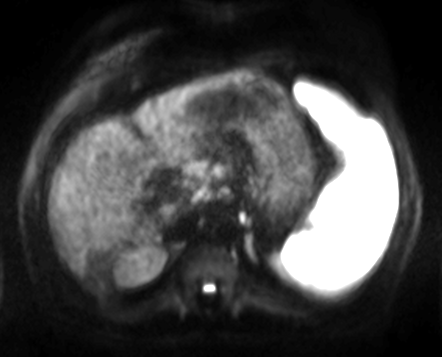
Hepatic MRI, axial slice.
DWI at high b-value, b800.
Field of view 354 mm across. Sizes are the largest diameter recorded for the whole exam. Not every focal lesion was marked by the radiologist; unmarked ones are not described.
Conclusion: This patient had no HCC. Known cirrhosis.